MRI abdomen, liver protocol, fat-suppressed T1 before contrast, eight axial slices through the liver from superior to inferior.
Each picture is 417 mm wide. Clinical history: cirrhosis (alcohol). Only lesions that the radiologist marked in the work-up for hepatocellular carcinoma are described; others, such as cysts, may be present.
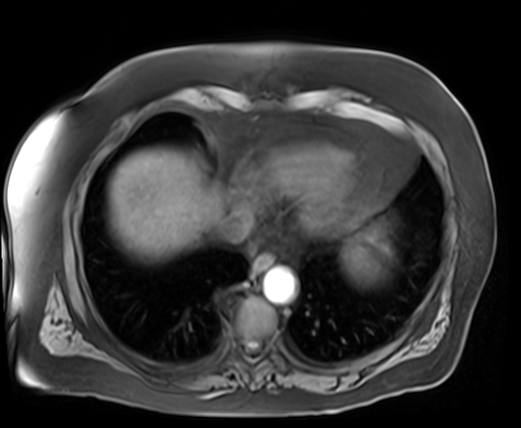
(1/8)
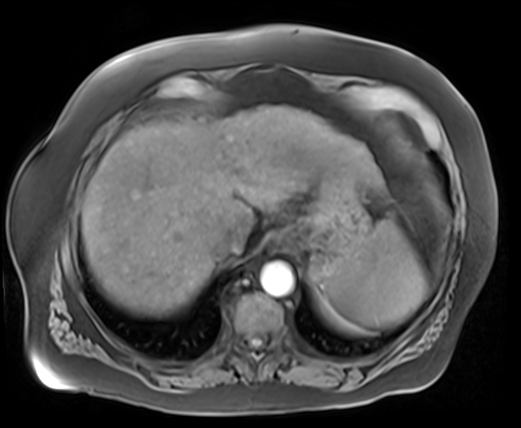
(2/8)
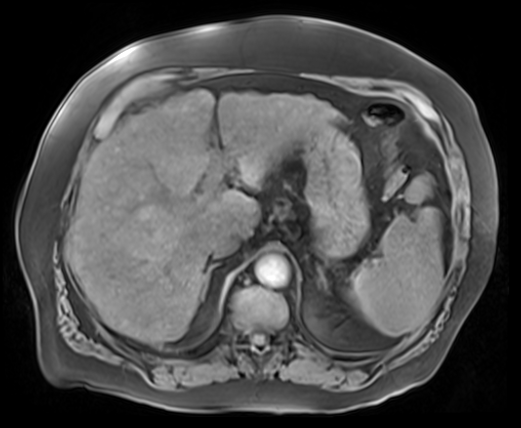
(3/8) A 14 mm segment V observation is brighter than the liver on pre-contrast T1.
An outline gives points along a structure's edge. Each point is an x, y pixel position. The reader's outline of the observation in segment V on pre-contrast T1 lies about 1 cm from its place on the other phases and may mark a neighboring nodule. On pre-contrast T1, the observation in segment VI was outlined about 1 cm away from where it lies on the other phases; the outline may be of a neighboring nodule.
The outline of the observation in segment V runs through (143, 208) (149, 208) (148, 216) (145, 219) (140, 217) (140, 211).
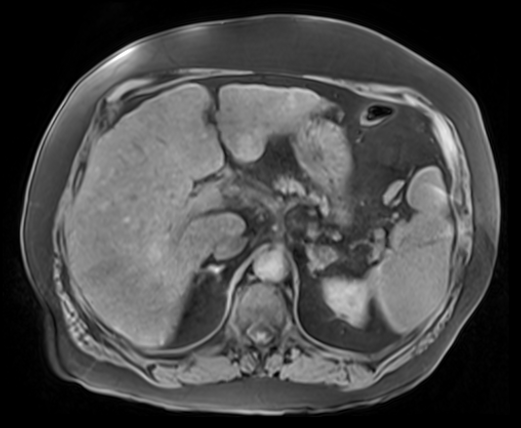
(4/8) A 17 mm observation in segment VI is brighter than the liver on pre-contrast T1. Outline of the observation in segment VI: (153, 245) (158, 250) (158, 258) (155, 262) (151, 262) (148, 257) (148, 251). An observation of 25 mm in segment III is hyperintense on pre-contrast T1. The outline of the observation in segment III runs through (247, 136) (257, 138) (261, 144) (260, 154) (256, 158) (245, 158) (239, 152) (239, 145) (242, 139).
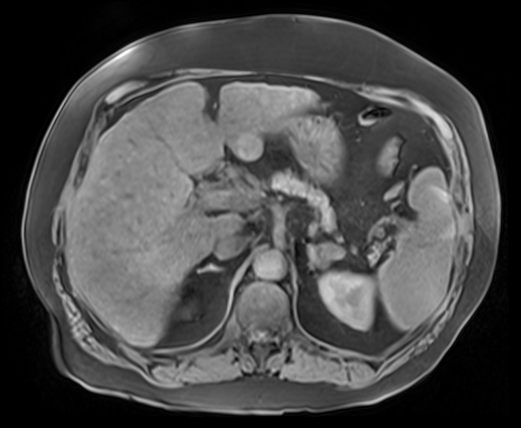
(5/8) The observation in segment III is seen again. Outline of the observation in segment III: (246, 133) (251, 133) (262, 141) (262, 153) (256, 160) (253, 161) (242, 159) (236, 151) (236, 144) (238, 139).
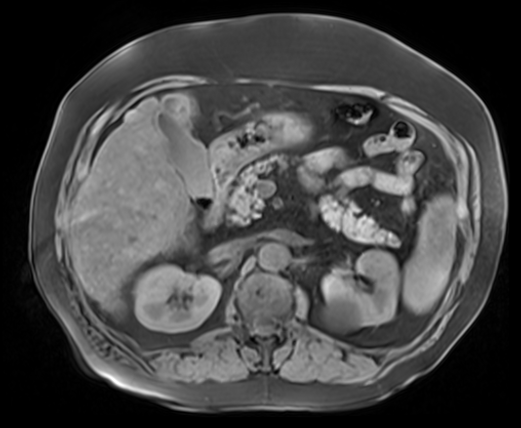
(6/8)
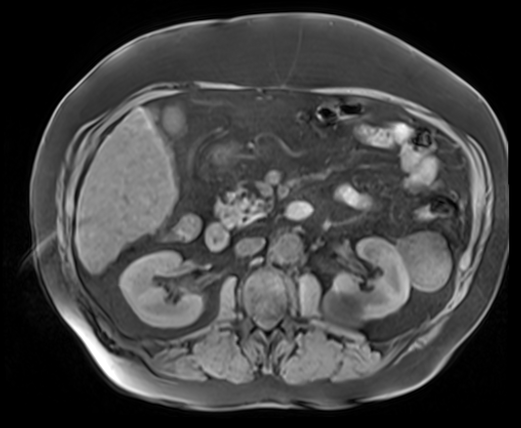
(7/8)
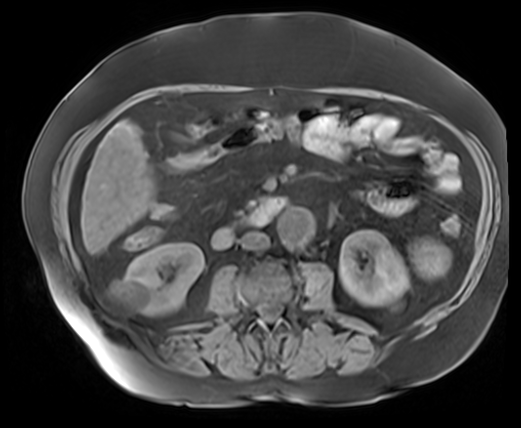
(8/8)
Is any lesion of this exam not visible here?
The observation of 15 mm in segment IV is not visible on pre-contrast T1. The 11 mm observation in segment VII cannot be told from the liver on pre-contrast T1.
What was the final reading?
Marked on the whole exam (five): observation of 15 mm in segment IV, LR-4, presumed dysplastic nodule; 11 mm observation in segment VII, LR-3, presumed dysplastic nodule; 17 mm segment VI observation, LR-5, HCC by imaging; 25 mm segment III observation, LR-5, HCC by imaging; 14 mm observation in segment V, LR-5, HCC by imaging. Multiple tumors, early stage by the Barcelona criteria. Background liver as recorded for the exam: moderate cirrhotic distortion and varices as a sign of portal hypertension.